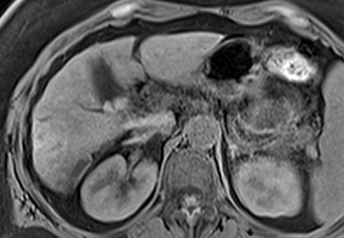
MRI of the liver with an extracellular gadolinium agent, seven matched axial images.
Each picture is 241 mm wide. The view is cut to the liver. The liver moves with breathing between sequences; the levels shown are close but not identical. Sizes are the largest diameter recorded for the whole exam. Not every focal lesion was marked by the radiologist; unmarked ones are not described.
Image 1: Pre-contrast T1 with fat suppression. The 1.3 cm segment 5 lesion cannot be told from the liver on pre-contrast T1.
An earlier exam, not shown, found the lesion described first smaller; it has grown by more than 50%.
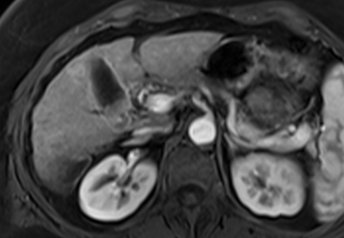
Image 2: Fat-suppressed T1, arterial phase. The lesion shows arterial phase hyperenhancement.
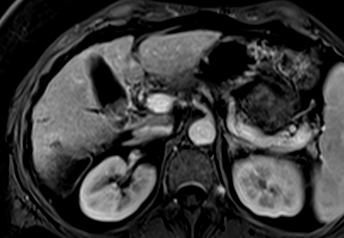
Image 3: Fat-suppressed T1, portal venous phase. The lesion has no correlate in the portal venous phase.
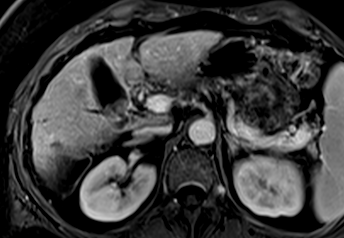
Image 4: Fat-suppressed T1, delayed phase. The lesion is not visible in the delayed phase.
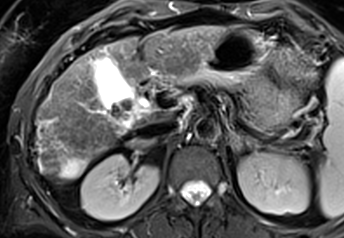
Image 5: T2 fat-sat. The lesion is mildly hyperintense on T2.
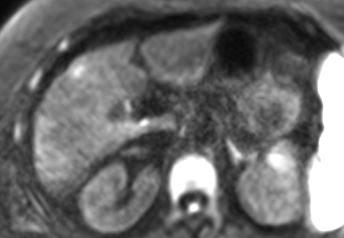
Image 6: DWI at high b-value (b = 800 s/mm²). The lesion has high signal on high b-value diffusion.
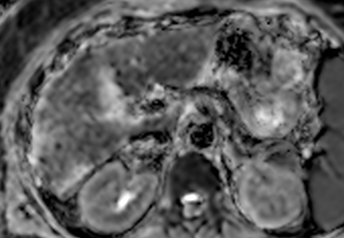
Image 7: ADC map. The lesion has a lower ADC than the liver.
FINDINGS: It restricts diffusion: bright at high b-value and dark on the ADC map.
Conclusion: 1.3 cm segment 5 lesion. LR-4, probably HCC. The major features alone would give LR-5; the radiologist chose one step lower. Biopsy: well differentiated hepatocellular carcinoma.